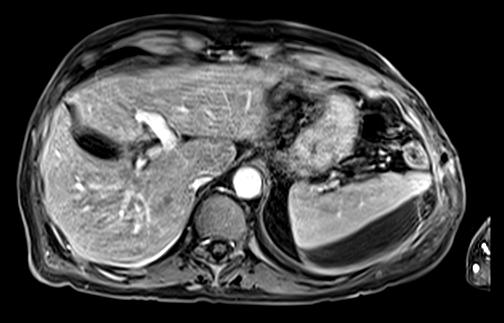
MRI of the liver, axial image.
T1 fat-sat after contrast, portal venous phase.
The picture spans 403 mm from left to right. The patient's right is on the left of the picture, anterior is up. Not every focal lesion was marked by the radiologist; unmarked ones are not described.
FINDINGS: This image shows an observation of 35 mm in segment 7. It washes out in the portal venous phase. It is cut away from its widest part here. The radiologist also recorded an enhancing capsule in the portal venous phase.
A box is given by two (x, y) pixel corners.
Position of the observation: (154, 199)-(184, 227).